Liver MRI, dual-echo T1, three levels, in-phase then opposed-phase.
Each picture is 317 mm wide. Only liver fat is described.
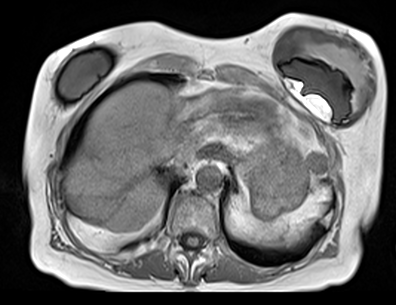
1. In-phase T1.
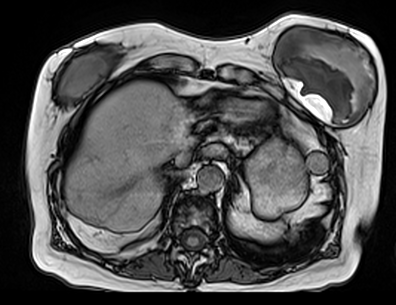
2. Opposed-phase T1.
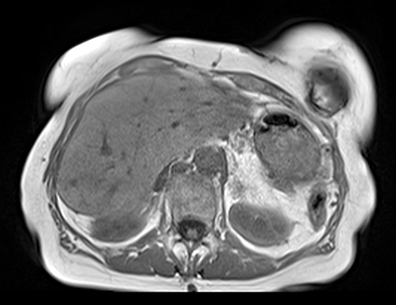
3. In-phase T1.
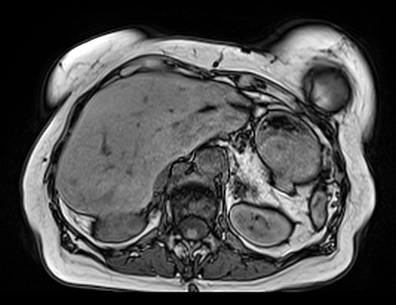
4. T1 out-of-phase.
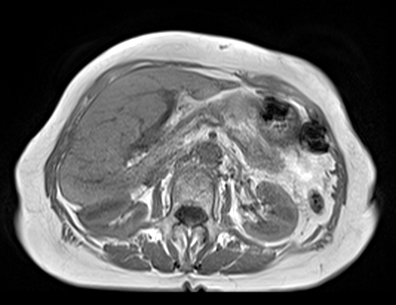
5. T1 in-phase.
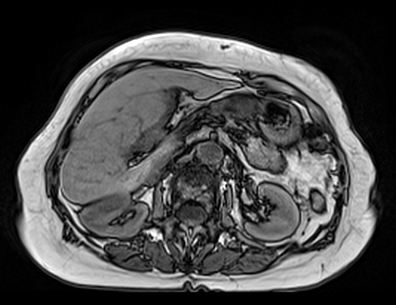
6. Opposed-phase T1.
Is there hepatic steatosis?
No hepatic steatosis was recorded. There is no clear signal loss from in-phase to opposed-phase.